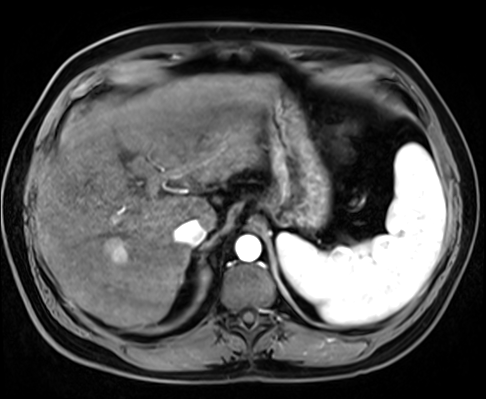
MRI abdomen, liver protocol, transverse image.
T1 fat-sat after contrast, arterial phase.
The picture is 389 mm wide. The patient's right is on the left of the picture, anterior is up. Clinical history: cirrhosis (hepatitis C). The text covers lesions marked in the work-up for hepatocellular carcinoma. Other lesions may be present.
Reading: There is a 29 mm segment 7 lesion. It shows arterial phase hyperenhancement.
IMPRESSION: Reading of the full exam: LI-RADS LR-5. Diagnosed as hepatocellular carcinoma on imaging.